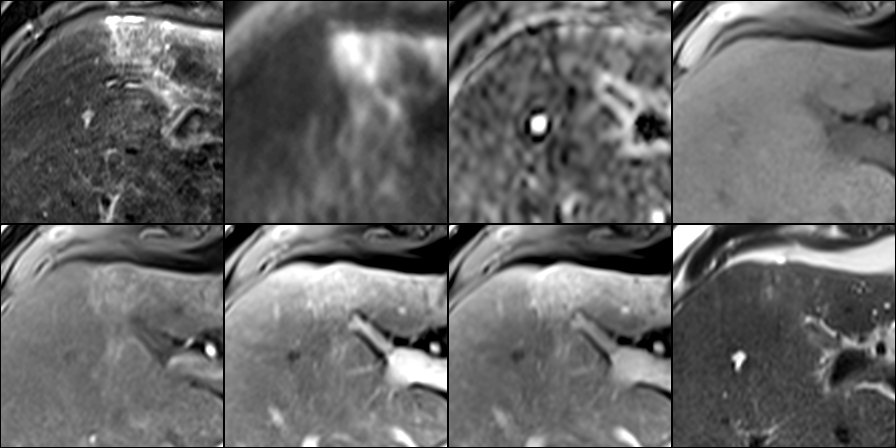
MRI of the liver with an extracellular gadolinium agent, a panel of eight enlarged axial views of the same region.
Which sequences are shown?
Top row, left to right: fat-suppressed T2; high-b DWI; ADC map; pre-contrast T1. Bottom row: arterial phase; portal venous phase; delayed phase; T2 HASTE.
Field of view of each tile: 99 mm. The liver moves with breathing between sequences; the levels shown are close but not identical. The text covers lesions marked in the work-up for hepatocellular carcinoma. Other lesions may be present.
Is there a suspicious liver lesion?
This patient had no HCC. Known cirrhosis.